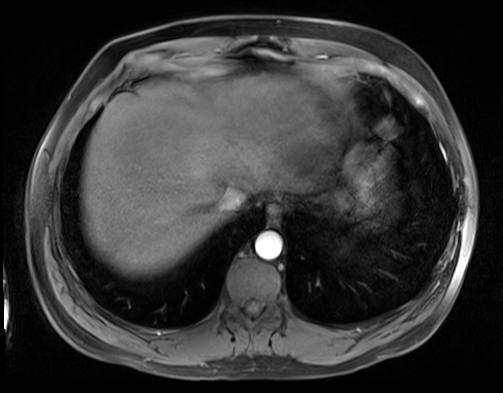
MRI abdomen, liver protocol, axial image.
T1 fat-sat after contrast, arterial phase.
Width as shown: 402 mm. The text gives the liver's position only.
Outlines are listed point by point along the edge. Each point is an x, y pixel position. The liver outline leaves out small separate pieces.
Liver outline: (254, 78) (292, 78) (325, 86) (330, 97) (334, 101) (338, 118) (340, 120) (341, 133) (336, 144) (325, 157) (301, 172) (275, 180) (265, 186) (248, 191) (244, 187) (235, 184) (232, 181) (225, 183) (215, 200) (213, 209) (223, 214) (226, 218) (217, 221) (184, 251) (164, 264) (143, 272) (128, 272) (115, 265) (93, 244) (89, 233) (89, 218) (87, 216) (86, 207) (87, 167) (89, 165) (94, 137) (102, 116) (120, 98) (124, 96) (139, 96) (147, 88) (167, 85) (179, 86) (182, 88) (208, 88) (229, 83) (243, 82).